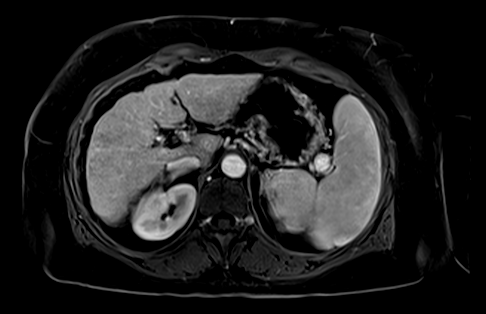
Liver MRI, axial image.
Fat-suppressed T1, portal venous phase.
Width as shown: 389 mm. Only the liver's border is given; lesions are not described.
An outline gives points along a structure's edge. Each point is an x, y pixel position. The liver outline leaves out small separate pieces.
Liver outline: 190,75 255,77 255,80 232,109 217,120 197,119 182,96 177,91 173,91 169,95 169,101 173,106 178,107 181,117 180,120 174,123 158,123 154,127 151,135 156,144 164,151 172,151 193,145 201,135 217,138 217,144 205,163 203,163 200,154 196,152 169,159 160,168 157,178 136,193 117,218 104,217 95,207 89,186 89,152 92,148 96,126 119,102 129,95 144,93 148,87 172,81 177,82.